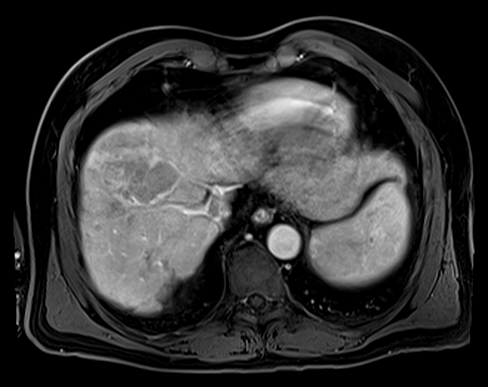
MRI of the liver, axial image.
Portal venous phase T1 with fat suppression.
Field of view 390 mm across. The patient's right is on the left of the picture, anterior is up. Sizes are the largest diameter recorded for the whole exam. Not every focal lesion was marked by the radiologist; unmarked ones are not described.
FINDINGS: This image shows a 70 mm lesion in segment 8. It is darker than the liver in the portal venous phase (washout) and is bordered by an enhancing capsule.
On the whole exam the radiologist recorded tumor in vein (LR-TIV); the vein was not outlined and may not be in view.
Conclusion: Recorded diagnosis: HCC.